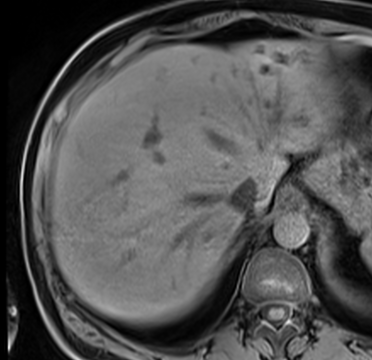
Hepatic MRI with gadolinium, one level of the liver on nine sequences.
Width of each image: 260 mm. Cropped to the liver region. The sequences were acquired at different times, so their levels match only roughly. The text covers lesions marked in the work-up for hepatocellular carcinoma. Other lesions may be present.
(1/9) Pre-contrast T1 with fat suppression.
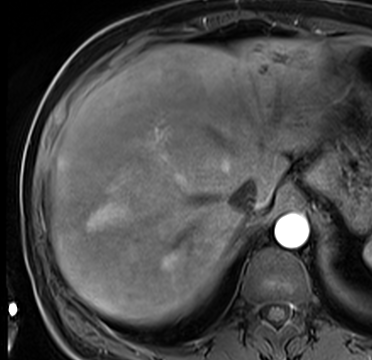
(2/9) Fat-suppressed T1, arterial phase.
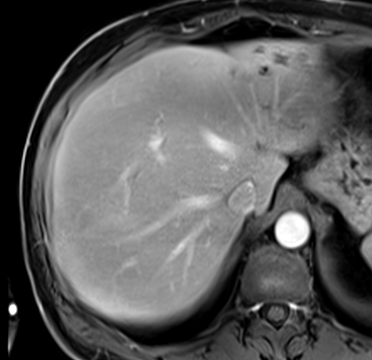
(3/9) T1 fat-sat after contrast, portal venous phase.
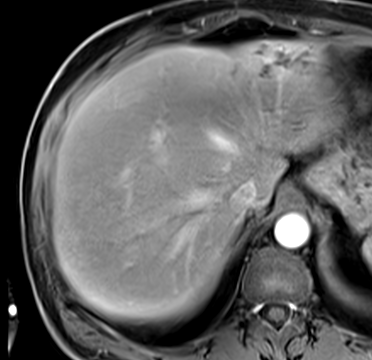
(4/9) Delayed phase T1 with fat suppression.
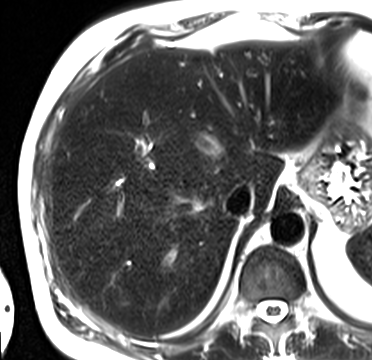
(5/9) T2 HASTE.
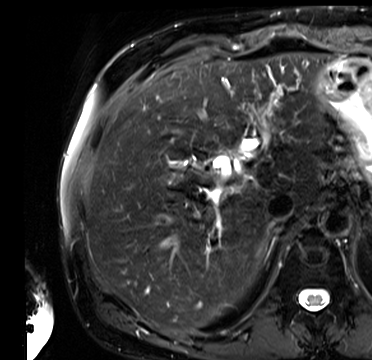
(6/9) T2 fat-sat.
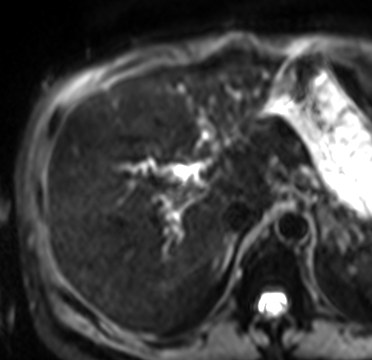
(7/9) DWI at low b-value, b50.
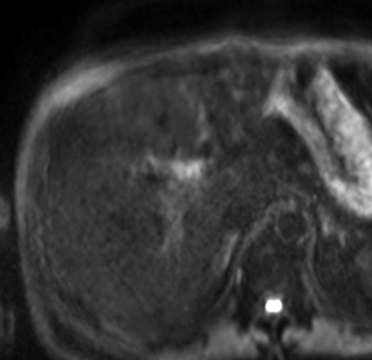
(8/9) Diffusion-weighted, high b-value, b600.
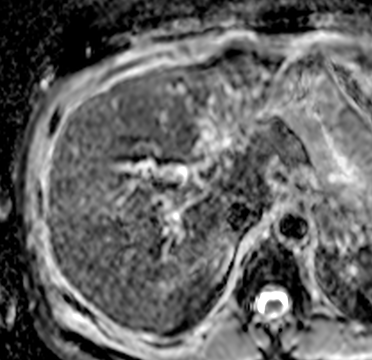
(9/9) Apparent diffusion coefficient map.
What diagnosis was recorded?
No HCC was found on this exam. Chronic liver disease without cirrhosis.